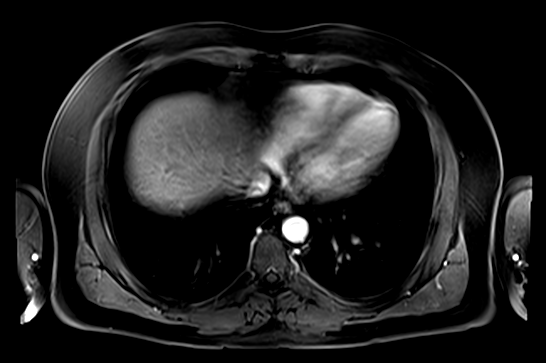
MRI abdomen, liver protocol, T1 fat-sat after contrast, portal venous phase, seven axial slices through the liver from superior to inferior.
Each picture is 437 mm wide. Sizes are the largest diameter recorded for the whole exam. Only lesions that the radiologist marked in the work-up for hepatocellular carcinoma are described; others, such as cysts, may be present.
(1/7)
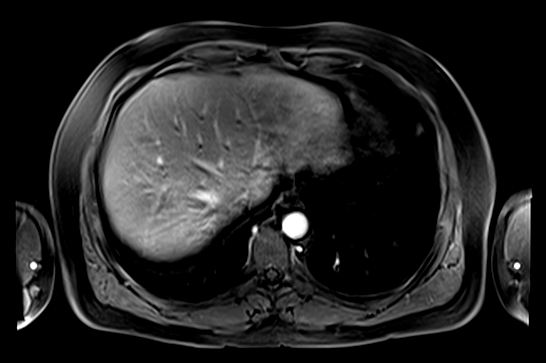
(2/7)
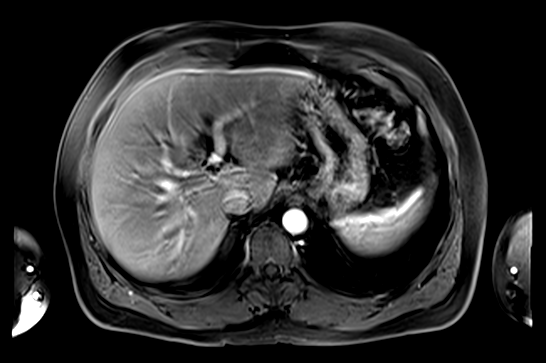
(3/7)
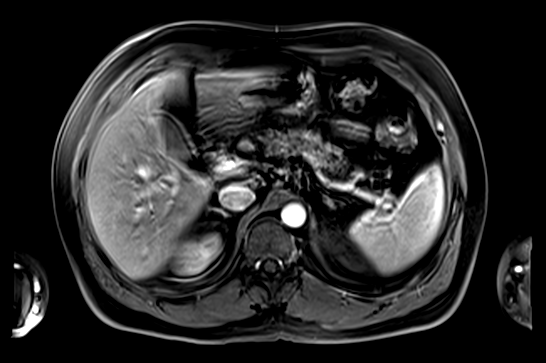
(4/7)
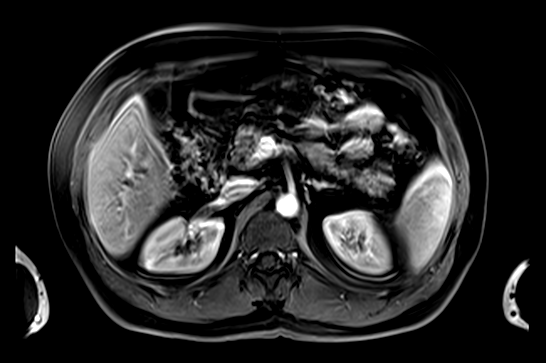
(5/7)
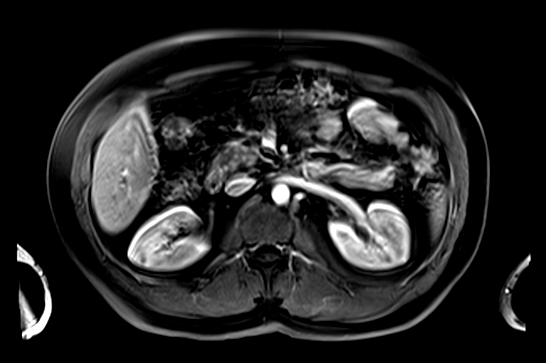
(6/7)
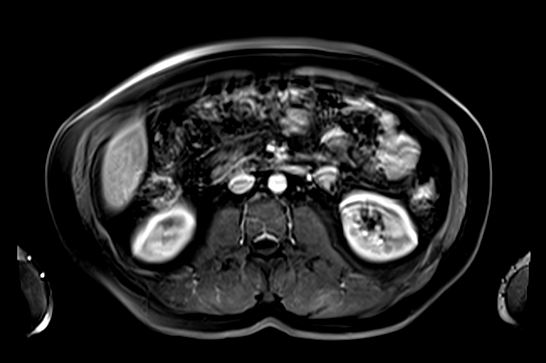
(7/7)
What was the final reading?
No hepatocellular carcinoma was diagnosed in this patient. Background: cirrhosis.